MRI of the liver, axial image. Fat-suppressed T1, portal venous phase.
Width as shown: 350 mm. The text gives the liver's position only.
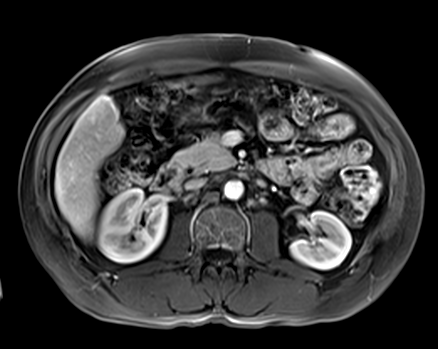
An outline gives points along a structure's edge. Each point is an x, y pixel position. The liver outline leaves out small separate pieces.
The outline of the liver runs through (99, 97) (111, 102) (115, 110) (113, 114) (113, 124) (115, 126) (120, 126) (121, 137) (116, 147) (109, 150) (101, 158) (93, 171) (93, 187) (95, 190) (96, 200) (98, 202) (98, 208) (93, 217) (93, 240) (91, 242) (84, 239) (75, 230) (72, 222) (67, 217) (62, 207) (59, 194) (59, 164) (60, 157) (69, 139) (74, 133) (77, 124) (82, 120) (86, 112). Another part of it: (186, 79) (218, 79) (215, 81) (190, 81) (183, 86) (175, 86) (173, 88) (168, 87) (170, 84) (180, 84).